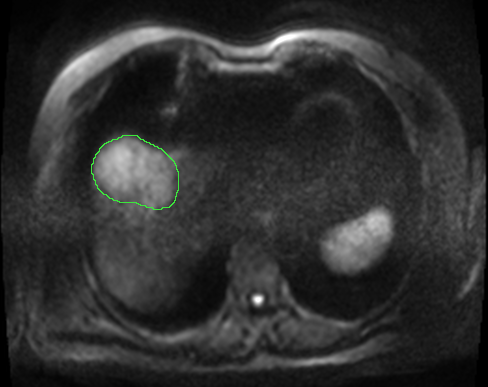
Liver MRI, transverse image.
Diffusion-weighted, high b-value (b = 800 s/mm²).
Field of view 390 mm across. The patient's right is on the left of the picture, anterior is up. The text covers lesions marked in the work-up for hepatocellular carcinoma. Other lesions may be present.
{"findings": "70 mm segment VIII observation. It is brighter than the liver on high b-value diffusion.",
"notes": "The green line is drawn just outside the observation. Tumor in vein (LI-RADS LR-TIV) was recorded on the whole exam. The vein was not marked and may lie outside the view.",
"impression": "Recorded as hepatocellular carcinoma."}